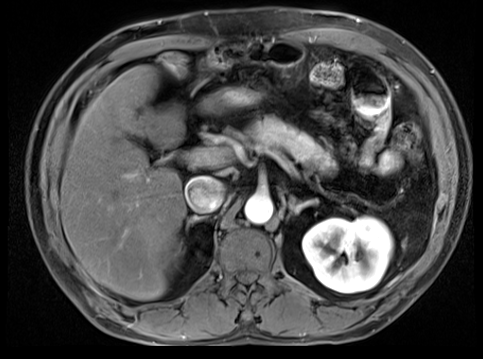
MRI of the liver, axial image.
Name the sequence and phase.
Fat-suppressed T1, arterial phase.
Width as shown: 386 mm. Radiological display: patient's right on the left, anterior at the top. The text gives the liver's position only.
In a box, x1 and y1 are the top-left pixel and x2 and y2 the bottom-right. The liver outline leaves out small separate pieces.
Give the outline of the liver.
The liver lies within x1=65 y1=67 x2=182 y2=297.